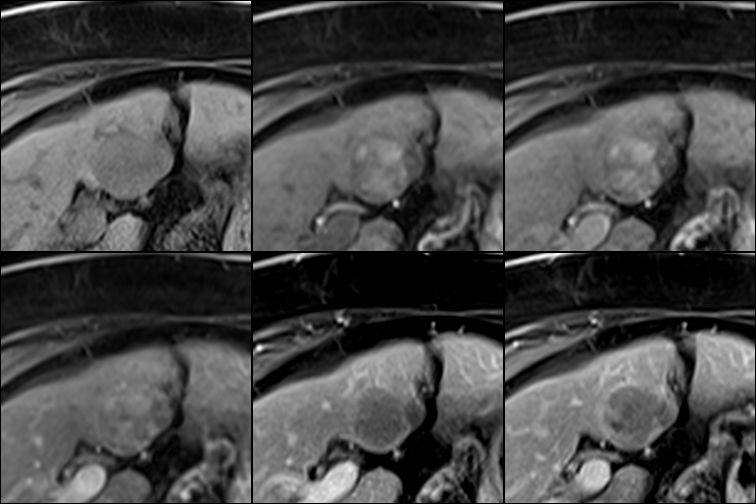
MRI abdomen, liver protocol with an extracellular gadolinium agent, six enlarged views of one part of the liver in one picture.
Top row, left to right: pre-contrast T1; arterial phase, first of three in one breath-hold; arterial phase, second of three in one breath-hold. Bottom row: arterial phase, third of three in one breath-hold; portal venous phase; delayed phase.
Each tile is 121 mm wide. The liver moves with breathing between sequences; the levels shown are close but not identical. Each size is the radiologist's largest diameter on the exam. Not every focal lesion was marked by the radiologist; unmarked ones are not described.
Reading: There is a 44 mm observation in segment 4. It is darker than the liver on pre-contrast T1. It is hyperenhancing in the arterial phase. It is darker than the liver in the portal venous phase (washout). It washes out in the delayed phase. An enhancing capsule was recorded for this lesion.
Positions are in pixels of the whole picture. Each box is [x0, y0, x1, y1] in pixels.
On the delayed phase tile, the observation lies within [603, 384, 676, 445].
Conclusion: 44 mm observation in segment 4. Major features: arterial phase hyperenhancement, washout and an enhancing capsule. Also recorded: fat in the lesion. LI-RADS category LR-5 (definitely HCC). Diagnosed as hepatocellular carcinoma on imaging.